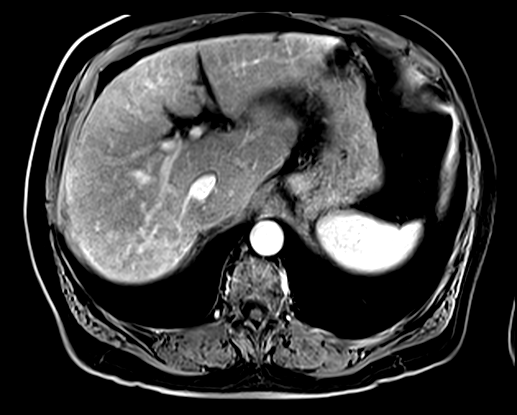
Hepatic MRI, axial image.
Fat-suppressed T1, delayed phase.
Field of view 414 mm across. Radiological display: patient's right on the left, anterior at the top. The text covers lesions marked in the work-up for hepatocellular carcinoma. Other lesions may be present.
- Findings: This image shows a 2.8 cm segment VII nodule. It shows washout in the delayed phase.
- Impression: On the whole exam it was read as LI-RADS category LR-5 (definitely HCC). Biopsy showed well differentiated hepatocellular carcinoma.